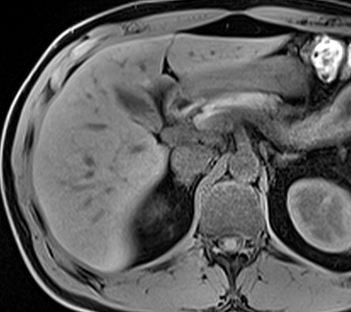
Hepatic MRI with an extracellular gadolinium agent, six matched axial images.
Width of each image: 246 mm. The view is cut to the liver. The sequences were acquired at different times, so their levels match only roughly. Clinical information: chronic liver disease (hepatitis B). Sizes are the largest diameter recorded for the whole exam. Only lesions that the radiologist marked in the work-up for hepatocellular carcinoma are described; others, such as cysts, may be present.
Image 1 of 6: Unenhanced T1 fat-sat.
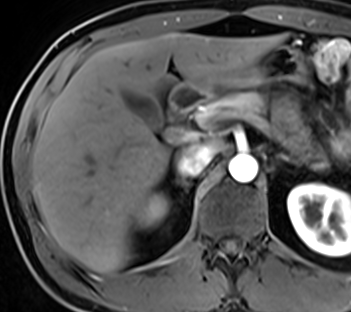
Image 2 of 6: Arterial phase, first of three in one breath-hold.
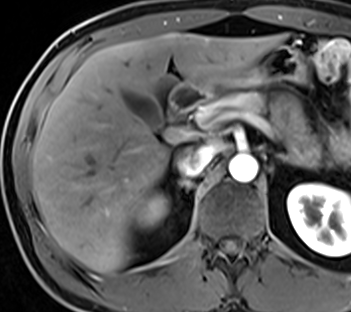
Image 3 of 6: Second of three arterial acquisitions.
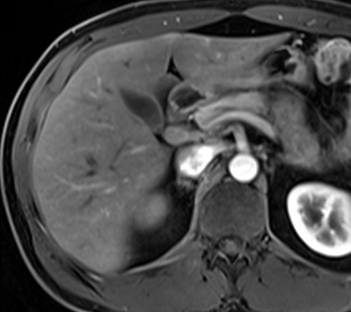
Image 4 of 6: Arterial phase, third of three in one breath-hold.
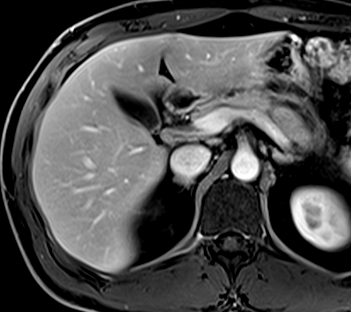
Image 5 of 6: Portal venous phase T1 with fat suppression.
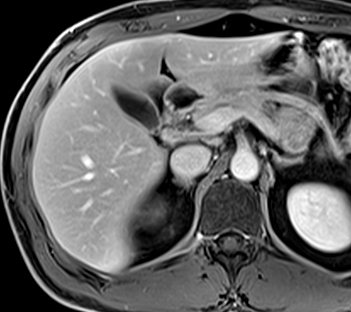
Image 6 of 6: Delayed phase T1 with fat suppression.
{"impression": "No hepatocellular carcinoma was diagnosed in this patient."}